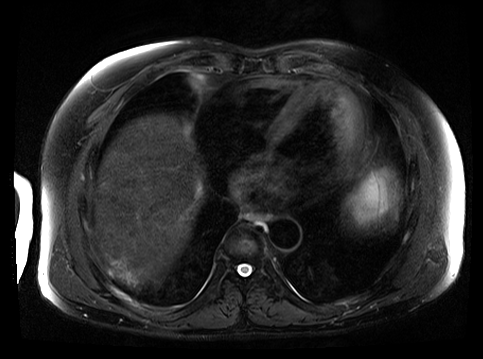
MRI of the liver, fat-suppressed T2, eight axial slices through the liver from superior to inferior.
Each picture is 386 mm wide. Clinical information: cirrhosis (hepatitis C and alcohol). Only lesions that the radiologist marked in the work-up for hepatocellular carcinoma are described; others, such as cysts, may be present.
1.
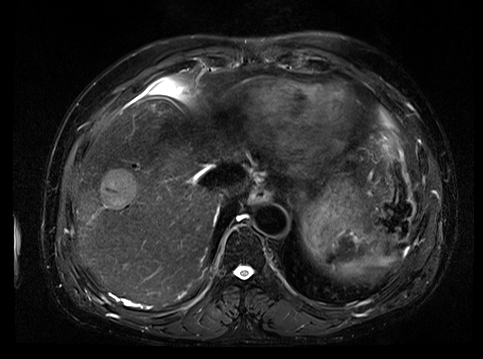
2. A 37 mm segment 8 observation is brighter than the liver on T2.
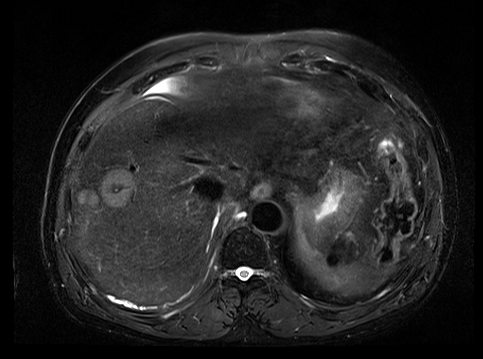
3. A 21 mm segment 8 observation has high signal on T2. The 37 mm observation in segment 8 is seen again.
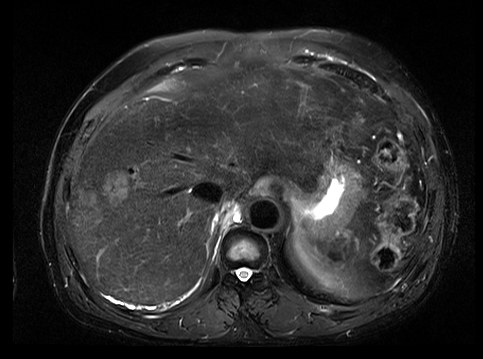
4. The 21 mm observation in segment 8 is seen again. The 37 mm observation in segment 8 is seen again.
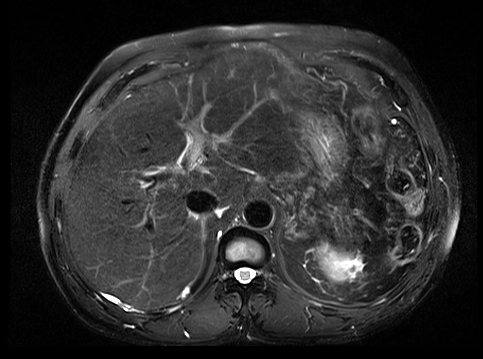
5.
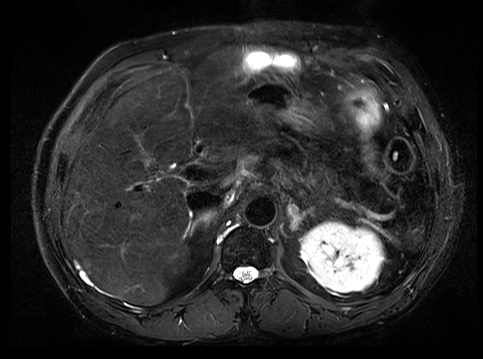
6.
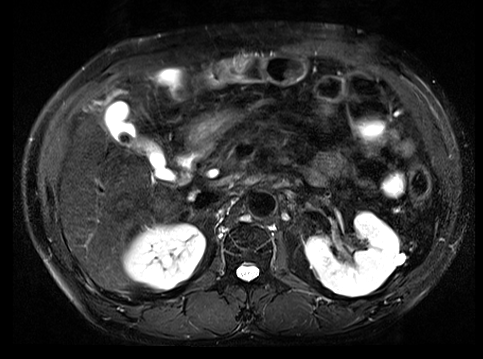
7.
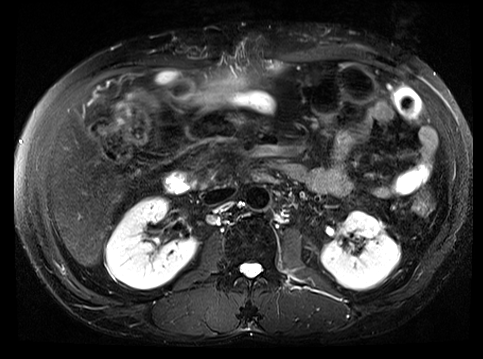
8.
Conclusion: Two lesions marked on this exam: 21 mm segment 8 observation, LR-5, HCC by imaging; 37 mm segment 8 observation, LR-5, biopsy-proven HCC. Recorded pattern: multiple tumors; Barcelona criteria: beyond early stage. Background liver as recorded for the exam: moderate cirrhotic distortion.